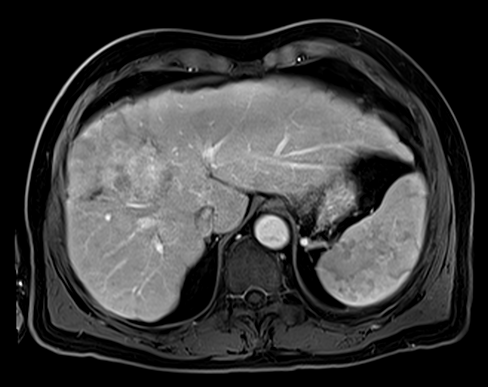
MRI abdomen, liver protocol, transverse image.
T1 fat-sat after contrast, portal venous phase.
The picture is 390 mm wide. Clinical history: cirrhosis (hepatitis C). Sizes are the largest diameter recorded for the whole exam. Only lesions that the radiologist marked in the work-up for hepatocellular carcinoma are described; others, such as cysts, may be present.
- Findings: This image shows a 70 mm segment 8 lesion. It is about isointense to the liver in the portal venous phase. The radiologist also recorded an enhancing capsule in the portal venous phase. Washout in the portal venous phase was recorded for this lesion and is subtle at most on this image.
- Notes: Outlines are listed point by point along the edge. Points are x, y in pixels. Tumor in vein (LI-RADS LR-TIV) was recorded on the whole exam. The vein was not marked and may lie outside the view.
- Position: Outline of the lesion: 117,144 126,145 132,150 150,147 166,164 164,183 152,199 146,202 127,201 105,179 105,168.
- Impression: Recorded diagnosis: HCC.